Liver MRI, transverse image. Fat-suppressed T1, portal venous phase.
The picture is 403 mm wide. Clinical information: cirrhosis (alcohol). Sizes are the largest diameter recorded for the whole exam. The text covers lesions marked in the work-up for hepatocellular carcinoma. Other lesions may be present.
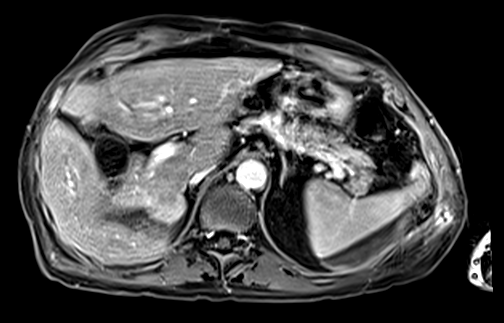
{"findings": "An observation of 35 mm in segment VII is seen. It is brighter than the liver in the portal venous phase. This slice passes off its center. The radiologist also recorded an enhancing capsule in the portal venous phase. Washout in the portal venous phase was recorded for this lesion but is not obvious on this image.",
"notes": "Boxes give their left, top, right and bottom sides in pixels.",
"position": "Position of the observation: left=150, top=191, right=182, bottom=225."}